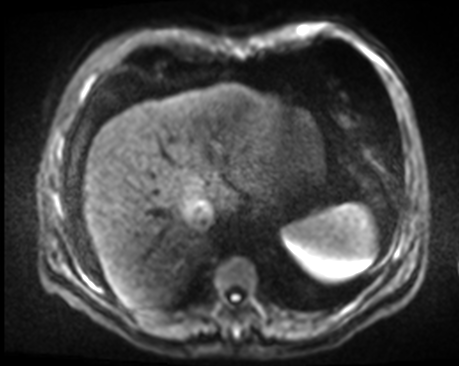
Liver MRI, axial slice.
Diffusion-weighted, high b-value (b = 800 s/mm²).
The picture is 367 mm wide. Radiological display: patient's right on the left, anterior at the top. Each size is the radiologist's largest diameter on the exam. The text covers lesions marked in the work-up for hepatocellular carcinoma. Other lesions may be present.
Findings: There is a lesion of 28 mm in segment 8. It has high signal on high b-value diffusion.
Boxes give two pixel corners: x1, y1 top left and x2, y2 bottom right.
The lesion lies within x1=185 y1=201 x2=212 y2=231.
IMPRESSION: On the whole exam it was read as LR-5 (definitely HCC). Biopsy showed hepatocellular carcinoma.